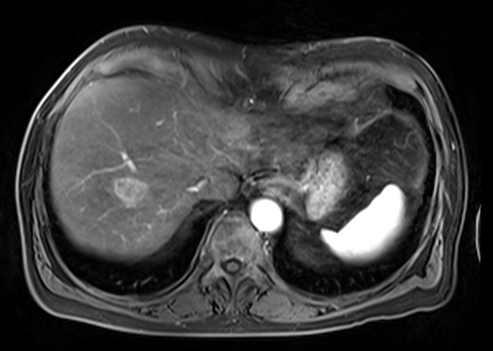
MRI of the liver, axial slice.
Fat-suppressed T1, arterial phase.
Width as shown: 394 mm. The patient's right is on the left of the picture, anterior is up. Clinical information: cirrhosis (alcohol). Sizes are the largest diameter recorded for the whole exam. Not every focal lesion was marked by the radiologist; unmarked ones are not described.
{"findings": "A 3.0 cm mass in segment VII is seen. It is hyperenhancing in the arterial phase.",
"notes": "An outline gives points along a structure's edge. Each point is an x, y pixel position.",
"position": "Outline of the mass: 119,181 144,182 147,183 147,189 135,202 127,202 120,197 116,191 116,186.", "impression": "On the whole exam it was read as LI-RADS category LR-5 (definitely HCC). Biopsy showed poorly differentiated hepatocellular carcinoma."}